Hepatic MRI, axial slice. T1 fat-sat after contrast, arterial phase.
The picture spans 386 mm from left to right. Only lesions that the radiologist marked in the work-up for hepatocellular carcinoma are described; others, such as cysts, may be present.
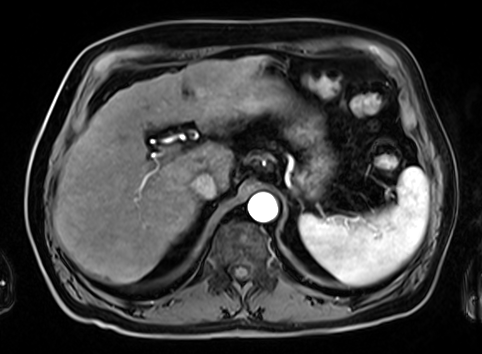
A 10 mm segment III observation is seen. It enhances more than the liver in the arterial phase.